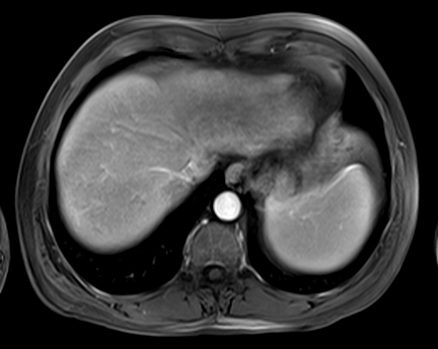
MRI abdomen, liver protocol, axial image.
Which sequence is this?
Portal venous phase T1 with fat suppression.
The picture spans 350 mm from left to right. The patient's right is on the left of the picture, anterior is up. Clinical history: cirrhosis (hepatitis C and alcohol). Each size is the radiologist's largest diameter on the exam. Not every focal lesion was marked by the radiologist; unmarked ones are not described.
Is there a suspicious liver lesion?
A 3.2 cm lesion in segment 7 is seen. It shows washout in the portal venous phase. An enhancing capsule in the portal venous phase was recorded for this lesion.
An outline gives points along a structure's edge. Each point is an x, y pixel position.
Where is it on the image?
The outline of the lesion runs through 177,176 180,178 188,178 192,185 192,190 183,199 177,202 171,202 166,198 164,194 164,187.
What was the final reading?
On the whole exam it was read as LI-RADS LR-5. Biopsy: moderately differentiated hepatocellular carcinoma.